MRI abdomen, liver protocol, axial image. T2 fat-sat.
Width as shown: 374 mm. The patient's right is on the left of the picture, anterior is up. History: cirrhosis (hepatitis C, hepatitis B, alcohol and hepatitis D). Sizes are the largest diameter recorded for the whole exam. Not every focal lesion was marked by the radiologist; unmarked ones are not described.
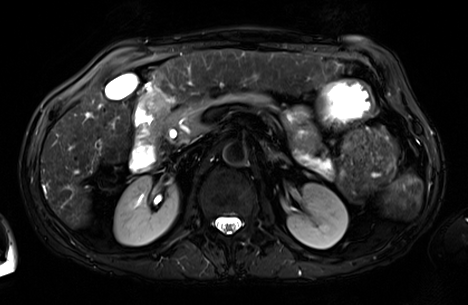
FINDINGS: There is a 26 mm segment 3 lesion. It is hyperintense on T2. 12 mm lesion in segment 3. It is hyperintense on T2.
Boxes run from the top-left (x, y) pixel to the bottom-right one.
Bounding box of the 26 mm lesion in segment 3: (142, 90) to (169, 115). Bounding box of the 12 mm lesion in segment 3: (152, 72) to (163, 85).
IMPRESSION: Whole exam. The 26 mm lesion in segment 3: LR-5, biopsy-proven HCC. The 12 mm lesion in segment 3: LR-4, presumed dysplastic nodule.